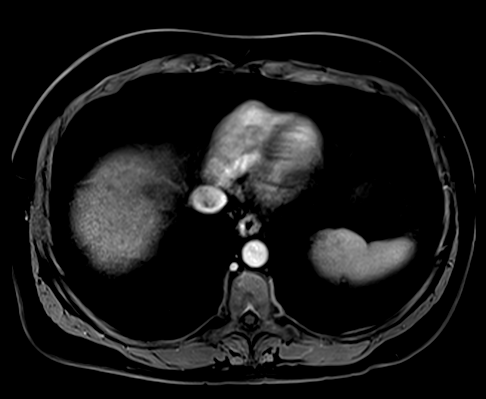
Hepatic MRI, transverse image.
T1 fat-sat after contrast, delayed phase.
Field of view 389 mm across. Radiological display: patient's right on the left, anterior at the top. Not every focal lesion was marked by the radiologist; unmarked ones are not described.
{"findings": "A nodule of 1.4 cm in segment VIII is seen. It is darker than the liver in the delayed phase (washout). This slice passes off its center.", "impression": "With all sequences, the radiologist's category is LI-RADS LR-4. The radiologist's working diagnosis was a dysplastic nodule."}